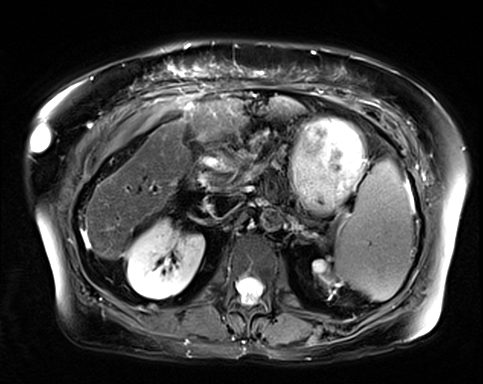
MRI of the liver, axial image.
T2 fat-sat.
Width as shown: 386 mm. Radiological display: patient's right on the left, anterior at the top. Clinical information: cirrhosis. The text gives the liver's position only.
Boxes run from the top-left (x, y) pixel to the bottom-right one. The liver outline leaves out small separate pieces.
Bounding box of the liver: (89, 103) to (244, 256). Another part of it: (270, 97) to (304, 117).